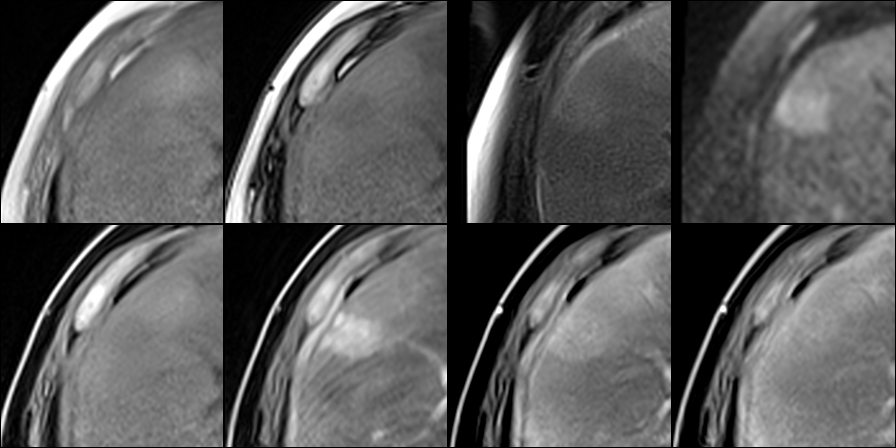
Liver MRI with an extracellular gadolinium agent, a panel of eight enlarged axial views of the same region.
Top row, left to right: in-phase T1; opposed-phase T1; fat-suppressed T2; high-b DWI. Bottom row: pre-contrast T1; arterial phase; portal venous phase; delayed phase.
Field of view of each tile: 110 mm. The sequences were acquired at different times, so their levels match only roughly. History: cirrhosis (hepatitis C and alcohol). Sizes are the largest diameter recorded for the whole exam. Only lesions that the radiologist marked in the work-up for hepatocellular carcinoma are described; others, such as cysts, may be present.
{"findings": "There is a 35 mm segment VIII lesion. It is mildly hyperintense on T2. It is brighter than the liver on high b-value diffusion. It has nearly the same signal as the liver on pre-contrast T1. It enhances more than the liver in the arterial phase. It is brighter than the liver in the portal venous phase and has no enhancing capsule. It is brighter than the liver in the delayed phase. Washout was recorded for this lesion but is not obvious on these views.",
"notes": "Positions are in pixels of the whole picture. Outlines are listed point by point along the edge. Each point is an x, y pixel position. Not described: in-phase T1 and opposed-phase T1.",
"position": "Outline of the 35 mm lesion in segment VIII on the delayed phase tile: 808,311 818,312 823,320 823,350 819,354 799,354 791,336 783,332 784,319 800,316.", "impression": "35 mm segment VIII lesion. Further features on the exam: fat in the lesion. LI-RADS LR-5. Biopsy: well differentiated hepatocellular carcinoma. Another marked finding is a lesion of 9 mm in segment VIII (LR-4, presumed dysplastic nodule)."}